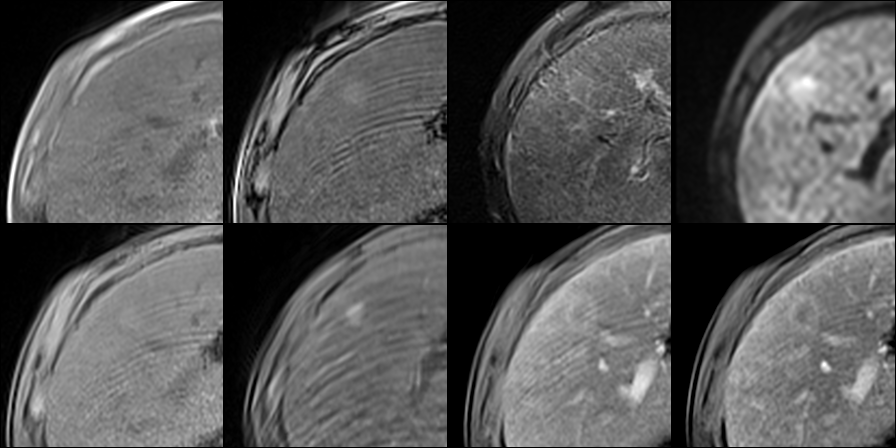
Hepatic MRI with gadolinium, a panel of eight enlarged axial views of the same region.
Tiles from left to right. Upper row: in-phase T1; opposed-phase T1; fat-suppressed T2; high-b DWI. Lower row: pre-contrast T1; arterial phase; portal venous phase; delayed phase.
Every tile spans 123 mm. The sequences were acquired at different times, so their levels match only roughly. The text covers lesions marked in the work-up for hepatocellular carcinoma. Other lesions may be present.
FINDINGS: This image shows a 22 mm segment V observation. It is mildly hyperintense on T2. It is hyperintense on high b-value diffusion. It is hyperenhancing in the arterial phase. It has nearly the same signal as the liver in the portal venous phase and is bordered by an enhancing capsule. It is partly darker than the liver in the delayed phase (subtle washout). It is not visible on pre-contrast T1.
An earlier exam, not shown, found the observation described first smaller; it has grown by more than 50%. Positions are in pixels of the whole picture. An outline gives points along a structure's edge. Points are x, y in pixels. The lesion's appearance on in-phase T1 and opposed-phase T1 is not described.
On the portal venous phase tile, the outline of the observation runs through (578, 297) (585, 297) (590, 302) (589, 322) (585, 330) (576, 330) (569, 323) (569, 311).
IMPRESSION: 22 mm segment V observation. LR-5 (definitely HCC). Biopsy showed poorly differentiated hepatocellular carcinoma.